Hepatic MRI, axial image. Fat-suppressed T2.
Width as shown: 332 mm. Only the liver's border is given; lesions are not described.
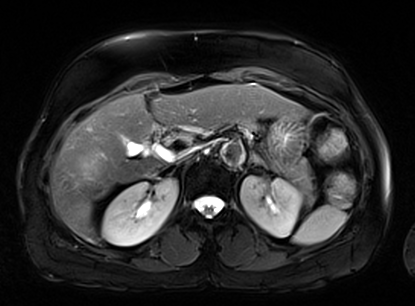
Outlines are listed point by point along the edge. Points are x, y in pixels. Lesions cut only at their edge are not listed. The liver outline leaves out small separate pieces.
Liver outline: (140, 92) (145, 100) (148, 114) (154, 123) (143, 134) (125, 135) (125, 152) (130, 161) (149, 158) (154, 158) (156, 161) (136, 178) (132, 178) (128, 181) (114, 180) (95, 200) (92, 211) (91, 231) (85, 234) (80, 234) (71, 226) (70, 222) (65, 219) (64, 215) (59, 210) (56, 196) (54, 194) (53, 175) (59, 153) (73, 130) (90, 115) (122, 98) (138, 94). A separate part of the liver in this plane: (237, 85) (259, 85) (262, 88) (269, 89) (278, 95) (307, 108) (309, 112) (304, 116) (299, 117) (233, 117) (219, 122) (200, 123) (198, 125) (194, 125) (192, 123) (163, 122) (149, 105) (150, 100) (155, 100) (160, 97) (184, 97) (196, 91) (205, 91) (219, 86).